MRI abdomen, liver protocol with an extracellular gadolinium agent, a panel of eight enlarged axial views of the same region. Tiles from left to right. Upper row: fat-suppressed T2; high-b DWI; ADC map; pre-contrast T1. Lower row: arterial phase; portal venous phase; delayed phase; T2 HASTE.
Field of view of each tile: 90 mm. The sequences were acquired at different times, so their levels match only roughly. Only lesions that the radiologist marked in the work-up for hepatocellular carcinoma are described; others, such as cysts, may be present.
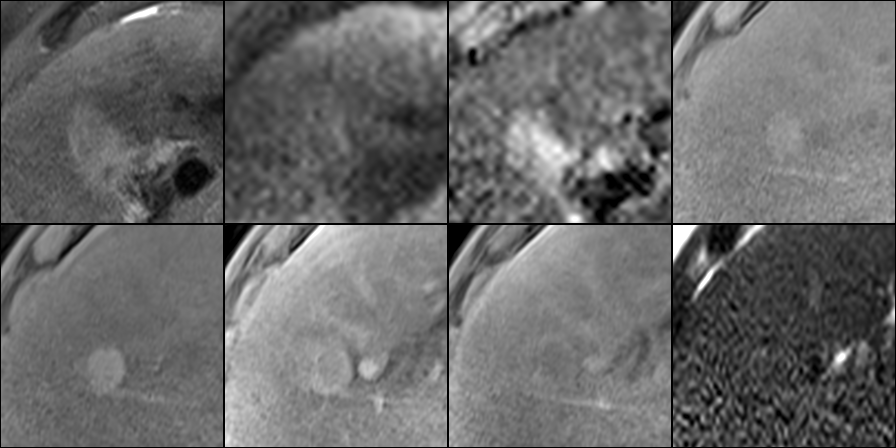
{"findings": "A segment 8 lesion is seen. It is about isointense to the liver on pre-contrast T1. It shows arterial phase hyperenhancement. It is about isointense to the liver in the portal venous phase. It is partly darker than the liver in the delayed phase (subtle washout). It has no correlate on high b-value diffusion. An enhancing capsule was recorded for this lesion.",
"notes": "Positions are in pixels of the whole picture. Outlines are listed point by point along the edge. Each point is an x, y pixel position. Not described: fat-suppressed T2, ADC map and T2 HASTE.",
"position": "Outline of the lesion on the arterial phase tile: 97,348 114,348 121,357 124,373 117,387 117,396 94,394 83,387 72,385 76,380 70,372 74,362.", "impression": "Segment 8 lesion. LI-RADS category LR-5 (definitely HCC). Diagnosed as hepatocellular carcinoma on imaging."}